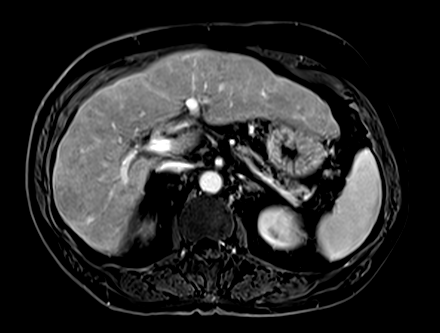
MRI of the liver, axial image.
Portal venous phase T1 with fat suppression.
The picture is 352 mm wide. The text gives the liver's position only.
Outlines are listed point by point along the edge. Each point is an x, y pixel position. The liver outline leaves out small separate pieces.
The outline of the liver runs through 183,54 222,54 224,56 239,56 257,62 279,81 294,84 324,102 337,124 337,133 334,135 312,134 275,116 253,116 226,123 213,123 204,116 201,100 196,95 188,95 183,100 181,110 178,113 151,123 133,135 126,144 139,157 155,158 156,160 147,173 138,197 137,206 125,228 120,251 103,252 81,236 69,224 57,203 57,163 63,140 72,122 95,96 131,78 146,75 165,60. Another part of it: 192,132 197,132 199,141 189,148 175,153 176,139.